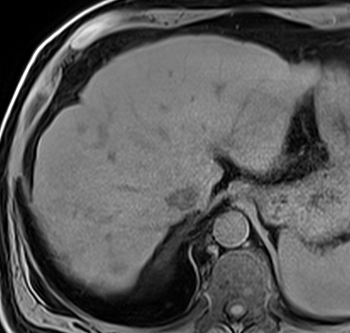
Hepatic MRI with an extracellular gadolinium agent, one level of the liver on eight sequences.
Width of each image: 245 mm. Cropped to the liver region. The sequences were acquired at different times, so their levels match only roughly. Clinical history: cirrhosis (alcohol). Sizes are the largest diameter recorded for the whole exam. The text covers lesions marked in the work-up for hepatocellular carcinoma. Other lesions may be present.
Image 1 of 8: Pre-contrast T1 with fat suppression. An observation of 12 mm in segment 8 is darker than the liver on pre-contrast T1.
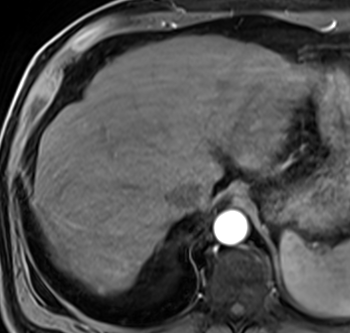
Image 2 of 8: Arterial phase, first of three in one breath-hold.
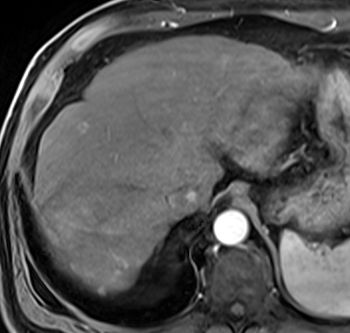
Image 3 of 8: Second of three arterial acquisitions.
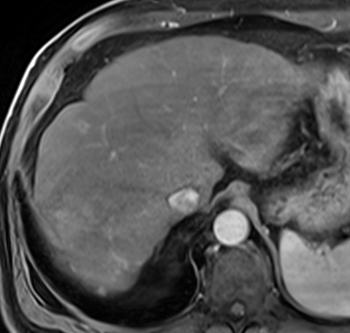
Image 4 of 8: Third of three arterial acquisitions. The observation in segment 8 is brighter than the liver in the arterial phase.
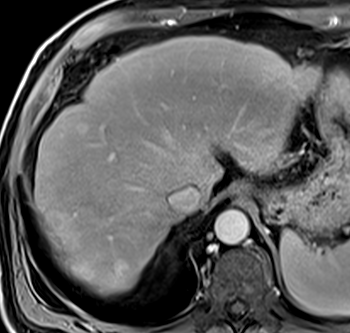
Image 5 of 8: Portal venous phase T1 with fat suppression. The observation in segment 8 does not wash out in the portal venous phase and shows no capsule.
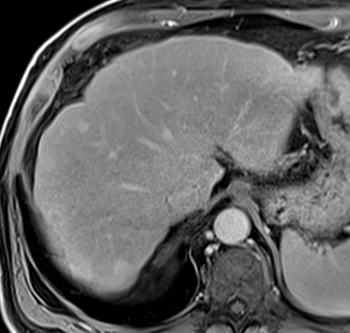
Image 6 of 8: T1 fat-sat after contrast, delayed phase. The observation in segment 8 shows no washout in the delayed phase.
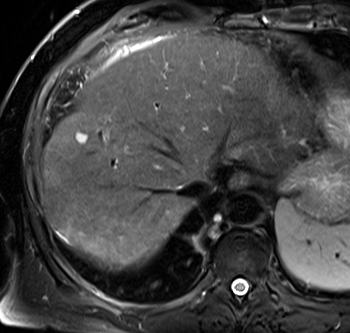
Image 7 of 8: T2 with fat suppression. The observation in segment 8 has high signal on T2.
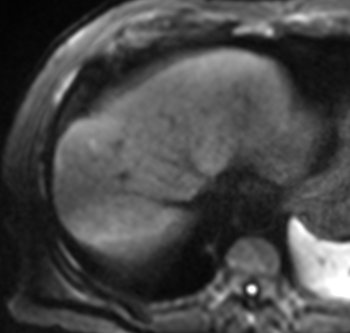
Image 8 of 8: Diffusion-weighted, high b-value, b600. The observation in segment 8 cannot be told from the liver on high b-value diffusion.
LR-2 (probably benign). Recorded as a hemangioma. A further 15 mm observation in segment 7 is also in view (LR-2, hemangioma).